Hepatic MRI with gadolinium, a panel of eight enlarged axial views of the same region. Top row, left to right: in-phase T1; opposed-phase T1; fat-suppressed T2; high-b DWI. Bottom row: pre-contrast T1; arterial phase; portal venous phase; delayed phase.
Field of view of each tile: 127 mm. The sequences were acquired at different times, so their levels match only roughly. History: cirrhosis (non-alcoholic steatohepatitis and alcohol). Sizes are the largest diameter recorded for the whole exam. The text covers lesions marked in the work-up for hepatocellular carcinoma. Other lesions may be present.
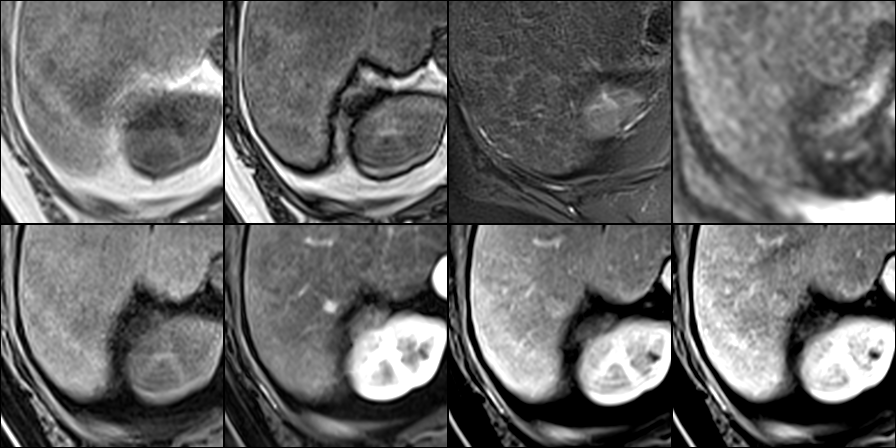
Description: This image shows a 12 mm observation in segment 6. It is slightly brighter than the liver on T2. It enhances more than the liver in the arterial phase. It has nearly the same signal as the liver in the portal venous phase and shows no capsule. It is about isointense to the liver in the delayed phase. It cannot be told from the liver on high b-value diffusion or on pre-contrast T1. Washout was recorded for this lesion and is subtle at most on these views.
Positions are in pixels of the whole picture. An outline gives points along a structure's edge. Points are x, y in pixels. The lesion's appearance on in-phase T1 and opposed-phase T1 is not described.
Outline of the observation on the arterial phase tile: (325, 300) (331, 300) (337, 304) (335, 314) (329, 314) (324, 309) (323, 302). On the fat-suppressed T2 tile, the outline of the observation runs through (548, 76) (555, 76) (559, 79) (559, 85) (556, 88) (547, 84).
Conclusion: Observation of 12 mm in segment 6. LR-5, definitely HCC. Diagnosed as hepatocellular carcinoma on imaging.